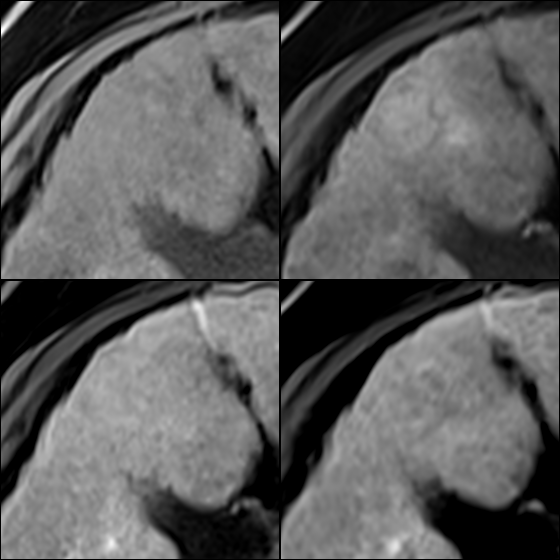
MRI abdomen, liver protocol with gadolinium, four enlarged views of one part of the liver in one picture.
Top row, left to right: pre-contrast T1; arterial phase. Bottom row: portal venous phase; delayed phase.
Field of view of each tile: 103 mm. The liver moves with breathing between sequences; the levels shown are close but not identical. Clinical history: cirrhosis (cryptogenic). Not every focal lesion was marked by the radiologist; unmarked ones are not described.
Findings: A 45 mm observation in segment 4 is seen. It is hyperenhancing in the arterial phase. It has nearly the same signal as the liver in the portal venous phase and shows no capsule. It shows subtle washout in the delayed phase. It has no correlate on pre-contrast T1.
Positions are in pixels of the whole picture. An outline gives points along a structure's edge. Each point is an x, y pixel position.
On the portal venous phase tile, the outline of the observation runs through (107, 359) (133, 359) (153, 366) (163, 376) (164, 383) (193, 412) (193, 431) (189, 438) (169, 439) (145, 429) (107, 426) (90, 405) (90, 389) (100, 366).
Conclusion: 45 mm observation in segment 4. LR-5 (definitely HCC). Diagnosed as hepatocellular carcinoma on imaging.